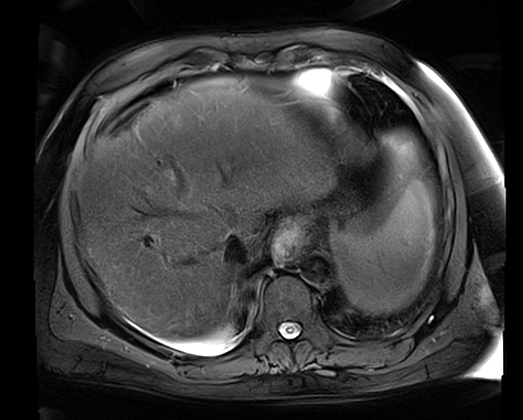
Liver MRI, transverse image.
T2 with fat suppression.
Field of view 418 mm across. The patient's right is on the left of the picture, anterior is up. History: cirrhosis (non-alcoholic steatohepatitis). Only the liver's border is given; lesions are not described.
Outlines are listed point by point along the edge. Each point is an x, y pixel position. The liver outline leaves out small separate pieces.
The liver's border passes through 202,90 232,90 255,98 264,99 290,113 308,131 318,147 319,153 327,168 328,187 326,190 307,199 274,203 264,208 260,212 252,231 244,237 240,237 235,232 228,232 219,248 219,258 227,268 232,267 232,269 228,281 228,287 226,289 225,299 219,312 210,321 195,327 182,331 162,331 144,321 135,310 130,310 119,304 113,296 108,286 107,279 102,273 101,267 92,248 89,228 87,226 86,212 84,209 84,197 90,173 93,168 108,149 122,136 131,130 158,105 170,99 192,95.